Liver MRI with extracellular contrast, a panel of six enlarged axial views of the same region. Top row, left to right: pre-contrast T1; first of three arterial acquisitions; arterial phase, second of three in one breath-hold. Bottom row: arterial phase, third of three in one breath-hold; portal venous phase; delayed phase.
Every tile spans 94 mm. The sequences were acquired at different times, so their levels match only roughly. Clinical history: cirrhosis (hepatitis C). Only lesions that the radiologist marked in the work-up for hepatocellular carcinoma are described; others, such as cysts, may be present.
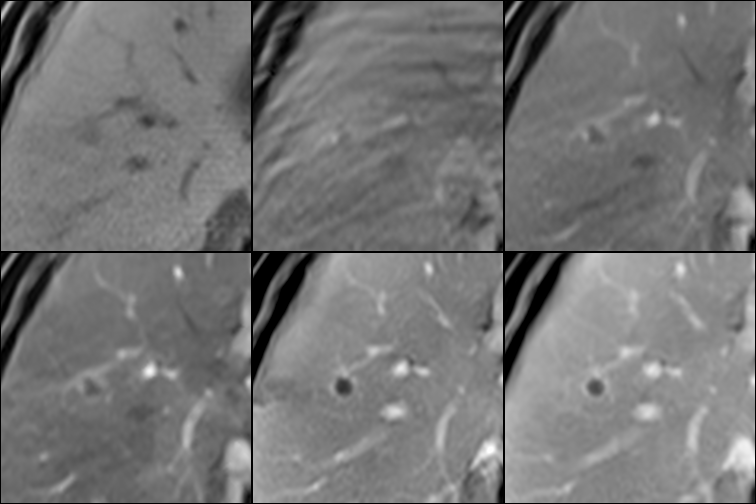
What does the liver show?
There is an observation of 12 mm in segment 8. It has low signal on pre-contrast T1. It enhances at its periphery in the arterial phase. It is darker than the liver in the portal venous phase. It is darker than the liver in the delayed phase. An enhancing capsule was recorded for this lesion.
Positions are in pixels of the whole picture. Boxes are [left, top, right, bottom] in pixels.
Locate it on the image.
Position of the observation on the third arterial phase tile: [78, 373, 106, 402].
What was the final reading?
12 mm observation in segment 8. Also recorded: fat in the lesion. LI-RADS LR-4. The major features alone give LR-3; ancillary features allow a step up to LR-4. Biopsy: moderately differentiated hepatocellular carcinoma.